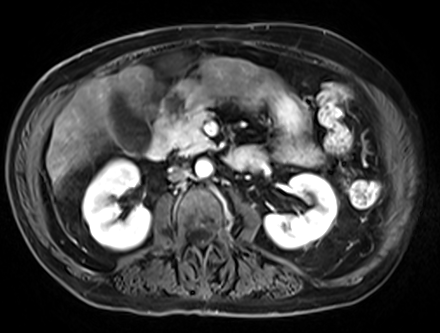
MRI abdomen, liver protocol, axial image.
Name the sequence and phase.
Fat-suppressed T1, arterial phase.
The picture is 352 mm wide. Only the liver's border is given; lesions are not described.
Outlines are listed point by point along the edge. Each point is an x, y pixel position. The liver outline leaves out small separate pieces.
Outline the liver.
The liver's border passes through 134,67 144,68 149,74 148,93 143,103 139,107 135,106 128,90 125,88 110,90 106,97 104,120 102,125 89,138 88,145 75,161 63,173 54,179 48,154 57,122 62,113 75,97 95,81 104,78 116,78. Another part of it: 214,58 251,63 259,68 272,72 267,72 263,79 249,91 238,94 215,94 207,89 204,80 204,71 206,68 204,62 205,60.